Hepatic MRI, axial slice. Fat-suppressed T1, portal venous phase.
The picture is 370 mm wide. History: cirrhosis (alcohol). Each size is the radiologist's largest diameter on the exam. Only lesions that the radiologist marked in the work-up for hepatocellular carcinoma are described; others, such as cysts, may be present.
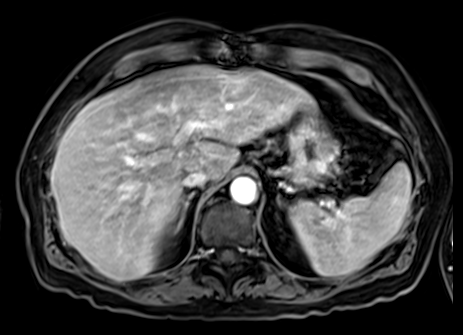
FINDINGS: A lesion in segments 2 and 4 is seen. It shows washout in the portal venous phase and has an enhancing capsule.
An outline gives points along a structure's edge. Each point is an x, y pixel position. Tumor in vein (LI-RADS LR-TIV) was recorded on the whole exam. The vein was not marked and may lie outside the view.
Outline of the lesion: 207,114 212,114 215,116 216,124 226,132 227,140 218,146 206,160 202,160 182,144 181,133 192,121 199,119.
Impression: Tissue diagnosis: well differentiated HCC.